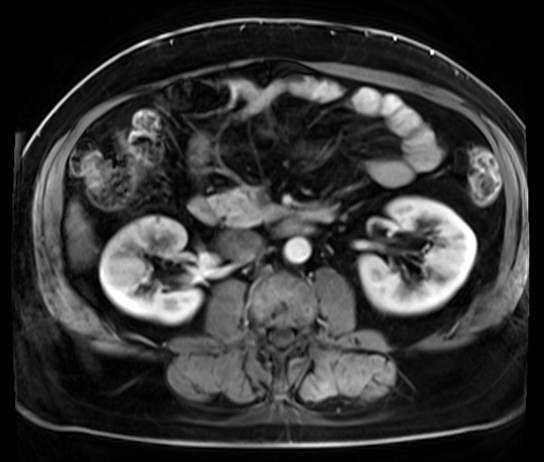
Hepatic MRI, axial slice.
Arterial phase T1 with fat suppression.
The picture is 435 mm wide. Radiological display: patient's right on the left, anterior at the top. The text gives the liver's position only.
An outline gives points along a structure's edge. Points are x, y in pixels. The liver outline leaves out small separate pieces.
The liver's border passes through (73, 202) (79, 206) (82, 217) (86, 222) (94, 241) (94, 265) (88, 269) (77, 267) (70, 249) (70, 236) (67, 231) (67, 215).